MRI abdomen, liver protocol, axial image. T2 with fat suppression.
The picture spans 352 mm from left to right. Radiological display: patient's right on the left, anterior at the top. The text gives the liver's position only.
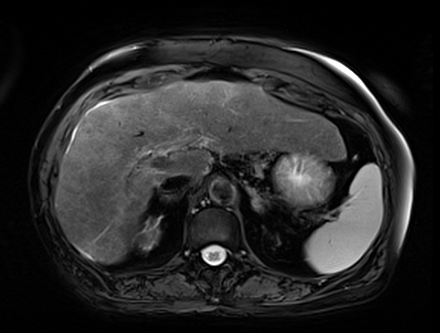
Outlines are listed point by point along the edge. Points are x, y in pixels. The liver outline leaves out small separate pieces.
Liver outline: 182,81 236,83 255,87 267,98 279,104 310,113 333,125 344,147 344,156 326,156 310,150 255,149 253,147 240,147 222,152 212,147 205,137 197,133 183,135 165,143 145,146 134,157 135,164 139,168 156,173 169,169 174,164 175,154 203,151 208,153 208,159 205,167 197,175 182,173 159,179 150,188 135,231 126,247 112,260 102,261 93,258 75,243 57,213 57,186 61,166 77,133 78,126 92,110 113,101 156,92.